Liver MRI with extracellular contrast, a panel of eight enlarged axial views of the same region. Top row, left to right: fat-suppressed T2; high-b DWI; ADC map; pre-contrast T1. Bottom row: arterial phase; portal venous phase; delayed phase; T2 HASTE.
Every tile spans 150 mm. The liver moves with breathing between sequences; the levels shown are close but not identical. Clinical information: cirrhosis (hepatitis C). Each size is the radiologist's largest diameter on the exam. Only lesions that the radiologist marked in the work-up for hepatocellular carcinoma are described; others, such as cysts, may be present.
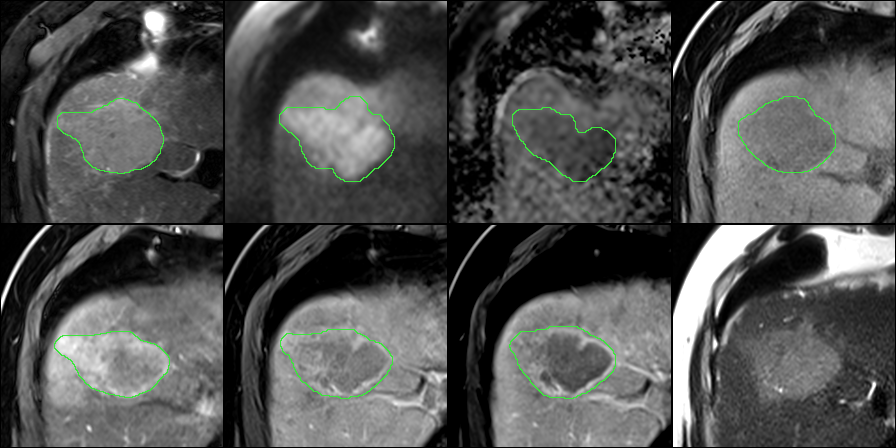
{"findings": "This image shows an observation of 7.0 cm in segment VIII. It is mildly hyperintense on T2. It has high signal on high b-value diffusion. It is dark on the ADC map. It is hypointense on pre-contrast T1. It enhances more than the liver in the arterial phase. It washes out in the portal venous phase and has an enhancing capsule. It is darker than the liver in the delayed phase (washout). The lesion's high signal on diffusion with a low ADC indicates restricted diffusion.",
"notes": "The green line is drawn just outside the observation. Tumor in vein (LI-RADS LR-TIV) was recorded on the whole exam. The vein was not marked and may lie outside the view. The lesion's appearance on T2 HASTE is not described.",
"impression": "7.0 cm observation in segment VIII. Further features on the exam: mosaic architecture, blood products in the lesion and necrosis. Recorded as hepatocellular carcinoma."}